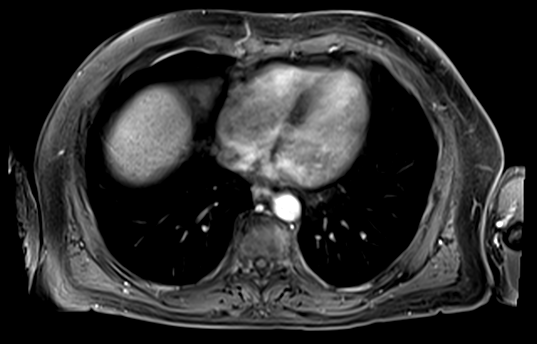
Hepatic MRI, T1 fat-sat after contrast, delayed phase, seven axial slices through the liver from superior to inferior.
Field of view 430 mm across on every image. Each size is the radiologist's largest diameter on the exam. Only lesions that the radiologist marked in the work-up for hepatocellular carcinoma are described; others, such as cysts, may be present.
1.
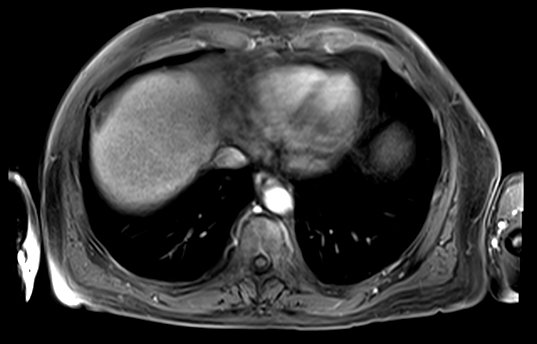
2.
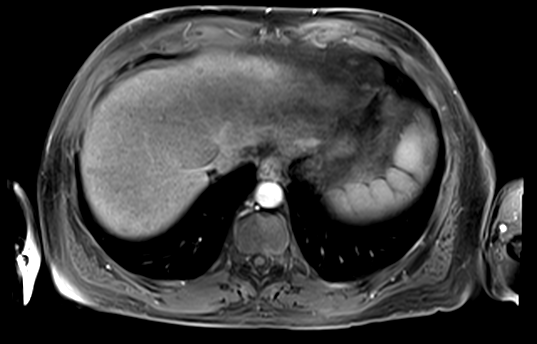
3.
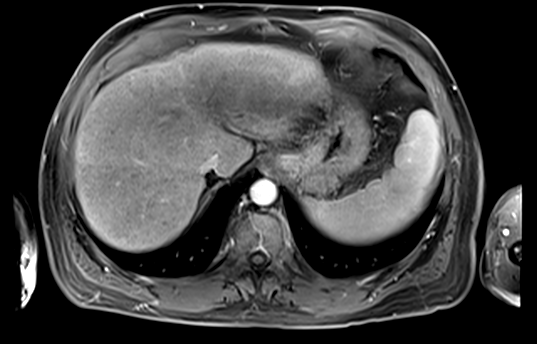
4.
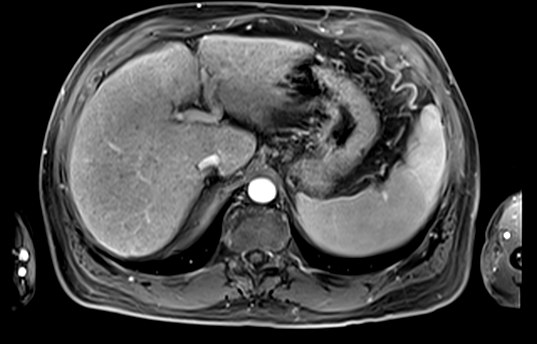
5.
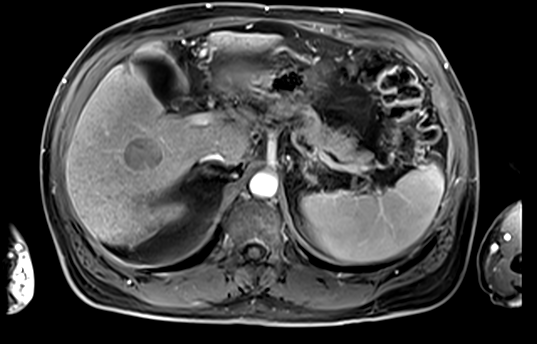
6. A lesion of 34 mm in segment 5 washes out in the delayed phase.
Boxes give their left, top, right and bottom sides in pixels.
Position of the lesion: left=124, top=138, right=162, bottom=172.
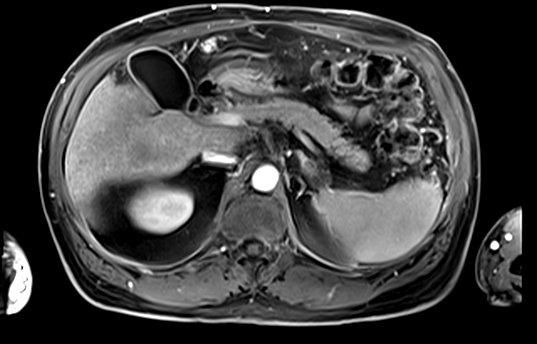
7.
One lesion marked on this exam: lesion of 34 mm in segment 5, LR-5, biopsy-proven HCC. Recorded pattern: single tumor; Barcelona criteria: early stage. Known cirrhosis. Background liver as recorded for the exam: moderate cirrhotic distortion.